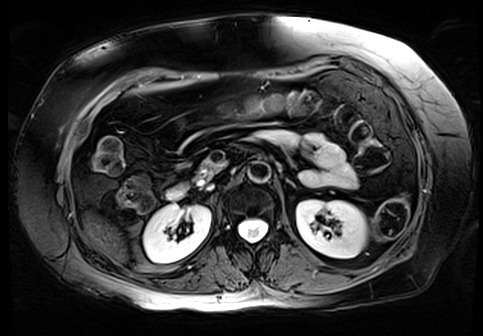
Hepatic MRI, axial slice.
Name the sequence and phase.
Fat-suppressed T2.
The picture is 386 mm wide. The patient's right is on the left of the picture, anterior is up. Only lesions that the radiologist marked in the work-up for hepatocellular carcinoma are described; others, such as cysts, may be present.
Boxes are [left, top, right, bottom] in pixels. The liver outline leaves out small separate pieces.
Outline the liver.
The liver lies within [84, 212, 128, 263].